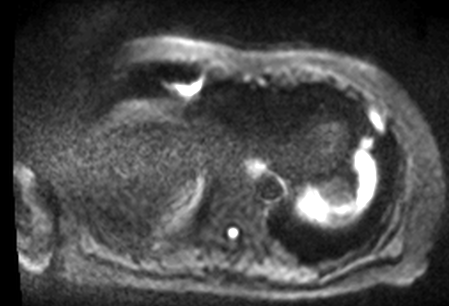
Hepatic MRI, DWI at high b-value (b = 800 s/mm²), series of seven axial images through the liver, cranial to caudal.
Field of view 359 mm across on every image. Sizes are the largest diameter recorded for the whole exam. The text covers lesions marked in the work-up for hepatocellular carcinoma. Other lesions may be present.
(1/7)
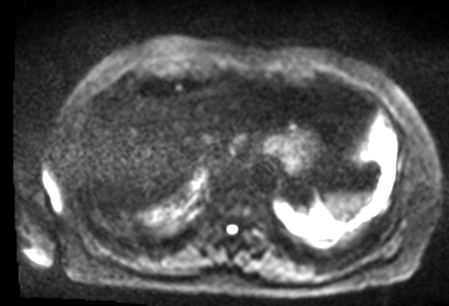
(2/7)
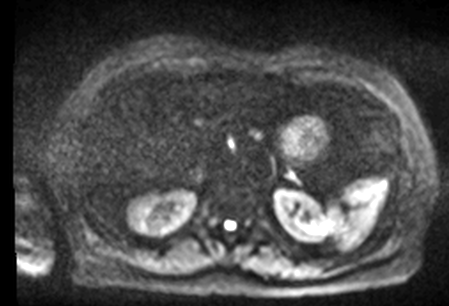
(3/7)
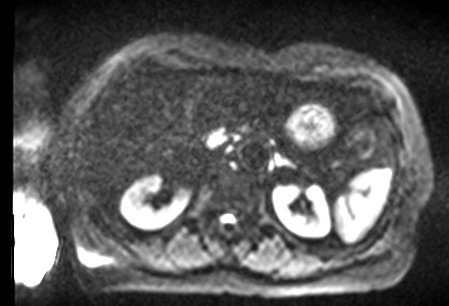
(4/7)
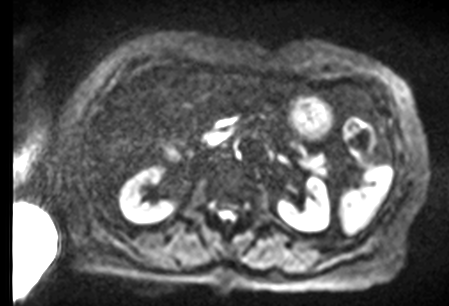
(5/7)
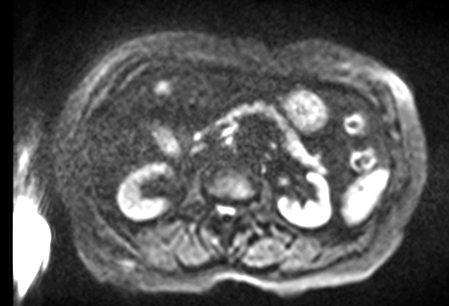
(6/7) A lesion of 14 mm in segment 4 is markedly hyperintense on high b-value diffusion.
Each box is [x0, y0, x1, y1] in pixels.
Position of the lesion: [157, 81, 168, 93].
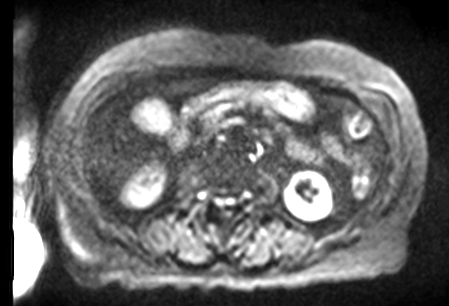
(7/7)
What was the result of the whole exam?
One lesion marked on this exam: 14 mm lesion in segment 4, LR-5, biopsy-proven HCC. Recorded pattern: single tumor; Barcelona criteria: very early stage. No cirrhosis was recorded. Background liver as recorded for the exam: no cirrhotic distortion.